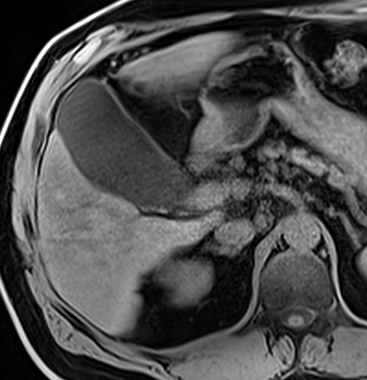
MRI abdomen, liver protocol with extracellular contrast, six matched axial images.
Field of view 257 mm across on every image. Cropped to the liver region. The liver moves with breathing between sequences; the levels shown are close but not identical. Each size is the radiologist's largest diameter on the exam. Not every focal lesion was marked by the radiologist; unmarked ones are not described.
(1/6) Pre-contrast T1 with fat suppression. An observation of 21 mm in segment VI is about isointense to the liver on pre-contrast T1.
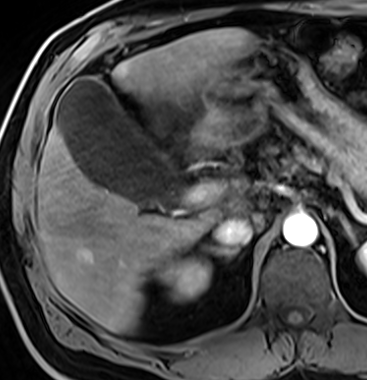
(2/6) First of three arterial acquisitions.
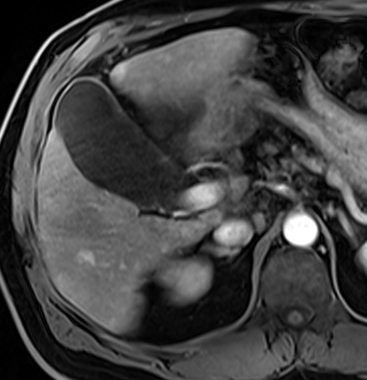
(3/6) Second of three arterial acquisitions.
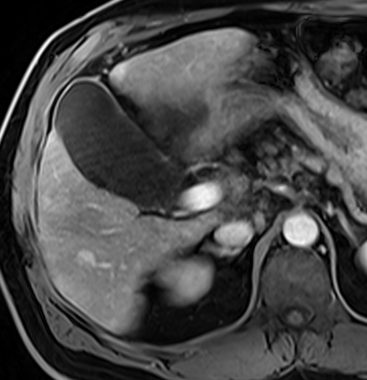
(4/6) Arterial phase, third of three in one breath-hold. The observation enhances more than the liver in the arterial phase.
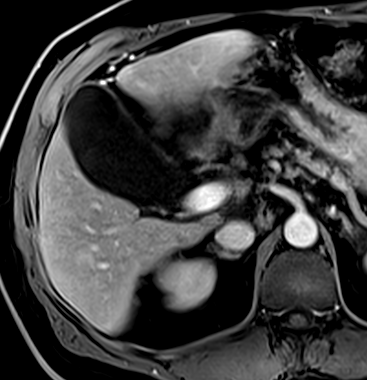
(5/6) T1 fat-sat after contrast, portal venous phase. The observation does not wash out in the portal venous phase and has no enhancing capsule.
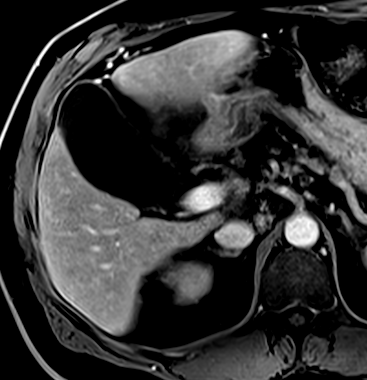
(6/6) Delayed phase T1 with fat suppression. The observation cannot be told from the liver in the delayed phase.
IMPRESSION: Observation of 21 mm in segment VI. LI-RADS category LR-3 (intermediate probability of malignancy). The major features alone would give LR-4; the radiologist chose one step lower. The radiologist's working diagnosis was a dysplastic nodule.